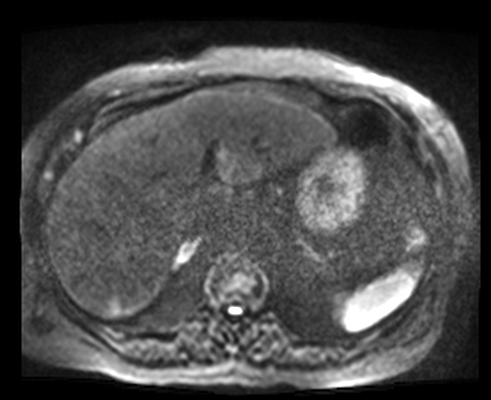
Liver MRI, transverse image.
Diffusion-weighted, high b-value (b = 800 s/mm²).
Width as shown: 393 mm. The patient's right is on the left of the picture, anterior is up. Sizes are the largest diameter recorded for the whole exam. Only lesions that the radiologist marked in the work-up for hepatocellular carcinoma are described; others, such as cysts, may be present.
FINDINGS: There is a nodule of 16 mm in segment VII. It has high signal on high b-value diffusion.
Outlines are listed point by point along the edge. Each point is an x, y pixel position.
The outline of the nodule runs through (114, 297) (118, 299) (118, 306) (120, 308) (120, 311) (117, 314) (110, 306).